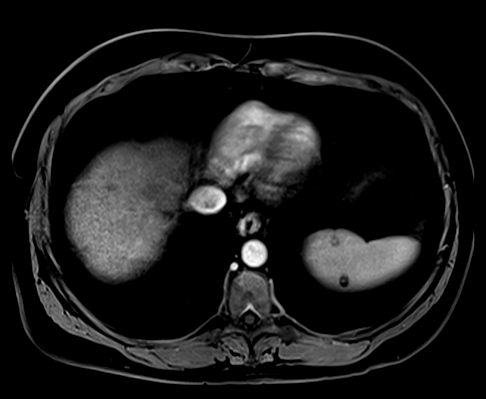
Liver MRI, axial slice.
Delayed phase T1 with fat suppression.
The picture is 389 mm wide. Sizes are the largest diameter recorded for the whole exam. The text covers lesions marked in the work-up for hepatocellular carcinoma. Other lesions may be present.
This image shows a lesion of 14 mm in segment 8. It shows washout in the delayed phase. This slice passes off its center.
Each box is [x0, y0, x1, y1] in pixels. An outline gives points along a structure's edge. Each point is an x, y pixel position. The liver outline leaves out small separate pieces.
The lesion lies within [108, 184, 117, 190]. On the whole exam it was read as LI-RADS category LR-4 (probably HCC). The radiologist's working diagnosis was a dysplastic nodule.
The outline of the liver runs through 184,123 196,125 203,133 202,165 191,185 180,197 177,205 177,221 175,223 174,234 171,242 163,250 160,256 153,261 147,270 129,285 117,285 102,281 93,273 92,269 80,257 74,248 71,247 66,239 66,207 68,205 69,190 72,183 80,175 80,172 87,163 92,160 112,139 159,135 164,132 171,132.